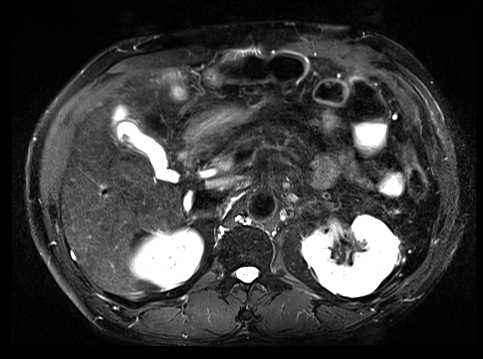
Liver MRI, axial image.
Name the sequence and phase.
Fat-suppressed T2.
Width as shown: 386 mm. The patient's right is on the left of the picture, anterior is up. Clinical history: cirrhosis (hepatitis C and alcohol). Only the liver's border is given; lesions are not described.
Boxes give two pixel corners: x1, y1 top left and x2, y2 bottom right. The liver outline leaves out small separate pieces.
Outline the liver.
Bounding box of the liver: x1=64 y1=80 x2=180 y2=293.